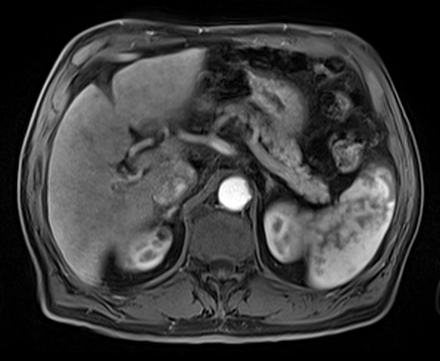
MRI abdomen, liver protocol, axial slice.
Arterial phase T1 with fat suppression.
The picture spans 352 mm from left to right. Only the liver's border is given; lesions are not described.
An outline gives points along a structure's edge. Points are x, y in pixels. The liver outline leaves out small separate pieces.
The outline of the liver runs through (193, 50) (202, 50) (202, 52) (186, 100) (168, 117) (150, 125) (135, 122) (132, 119) (125, 123) (110, 144) (111, 162) (109, 171) (113, 187) (117, 192) (138, 185) (172, 155) (178, 157) (189, 168) (191, 176) (182, 172) (170, 174) (151, 192) (150, 213) (104, 250) (98, 274) (95, 279) (92, 279) (81, 273) (66, 255) (52, 224) (50, 196) (54, 156) (63, 122) (77, 100) (90, 87) (113, 112) (117, 106) (114, 83) (120, 74) (140, 63) (166, 59).